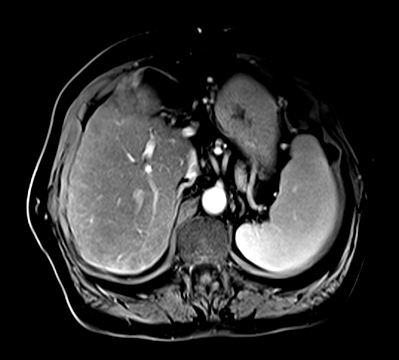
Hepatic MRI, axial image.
Fat-suppressed T1, portal venous phase.
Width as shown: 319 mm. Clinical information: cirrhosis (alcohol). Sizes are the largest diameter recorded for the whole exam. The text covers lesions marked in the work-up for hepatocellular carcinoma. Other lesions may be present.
Impression: This patient had no HCC.